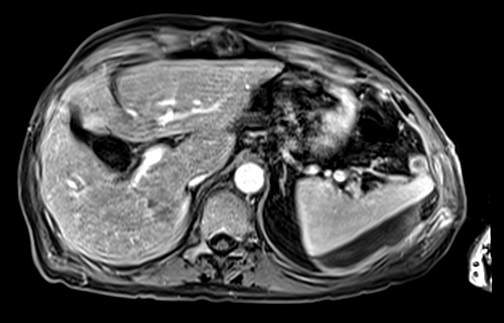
MRI of the liver, transverse image.
Fat-suppressed T1, portal venous phase.
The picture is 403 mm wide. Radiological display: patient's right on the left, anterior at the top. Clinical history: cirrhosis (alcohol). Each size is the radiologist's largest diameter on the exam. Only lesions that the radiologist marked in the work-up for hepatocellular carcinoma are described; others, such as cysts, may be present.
This image shows a lesion of 35 mm in segment VII. It is darker than the liver in the portal venous phase (washout) and has an enhancing capsule.
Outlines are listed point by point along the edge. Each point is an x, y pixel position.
The outline of the lesion runs through (159, 188) (176, 190) (184, 198) (184, 214) (182, 219) (177, 224) (156, 225) (145, 219) (145, 213) (143, 211) (143, 204) (145, 199) (152, 191). Reading of the full exam: LI-RADS LR-5. Tissue diagnosis: well differentiated HCC.